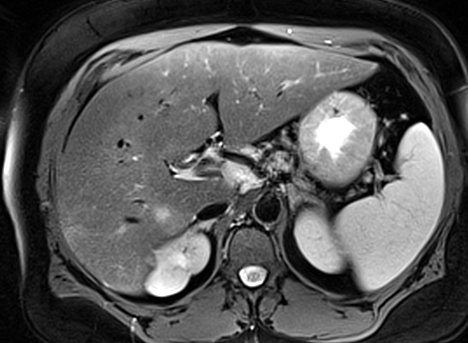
Liver MRI with extracellular contrast, six matched axial images.
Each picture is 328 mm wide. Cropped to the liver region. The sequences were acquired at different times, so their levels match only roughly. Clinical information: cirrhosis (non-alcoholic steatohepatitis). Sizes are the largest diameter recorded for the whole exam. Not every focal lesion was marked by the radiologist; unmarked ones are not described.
Image 1: T2 fat-sat.
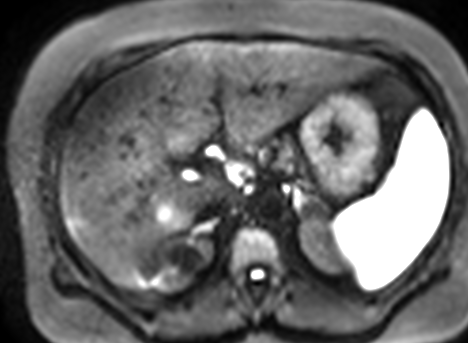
Image 2: Diffusion-weighted, high b-value, b800.
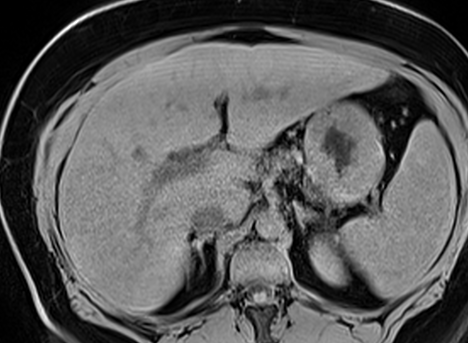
Image 3: Pre-contrast T1 with fat suppression.
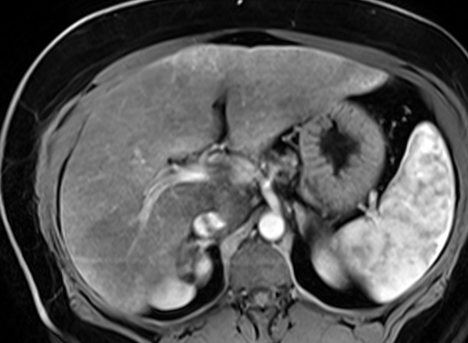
Image 4: Fat-suppressed T1, arterial phase.
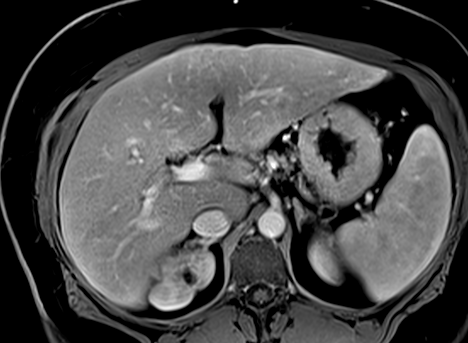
Image 5: T1 fat-sat after contrast, portal venous phase.
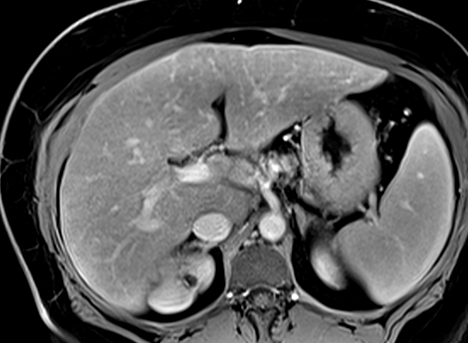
Image 6: Fat-suppressed T1, delayed phase.
- Impression: No HCC was found on this exam.